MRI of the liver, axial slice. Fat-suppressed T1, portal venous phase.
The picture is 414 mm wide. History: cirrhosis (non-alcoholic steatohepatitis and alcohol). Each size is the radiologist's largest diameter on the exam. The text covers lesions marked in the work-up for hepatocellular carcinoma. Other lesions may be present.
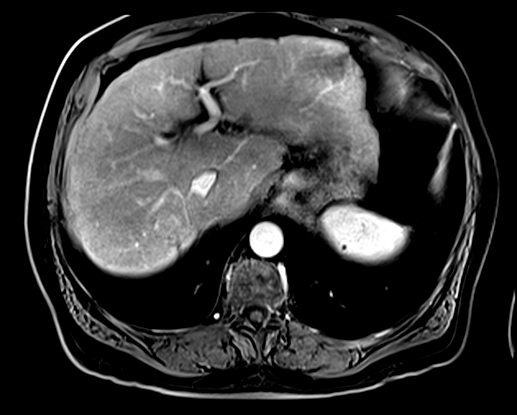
There is a nodule of 28 mm in segment 7. It has nearly the same signal as the liver in the portal venous phase and has no enhancing capsule. The radiologist also recorded washout in the portal venous phase, which is at most subtle on this image.
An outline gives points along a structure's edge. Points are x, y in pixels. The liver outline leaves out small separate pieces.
On the whole exam it was read as LR-5 (definitely HCC). Biopsy showed well differentiated hepatocellular carcinoma.
Liver outline: 300,38 334,41 355,61 362,84 363,105 376,136 375,180 361,168 347,142 320,137 312,142 294,143 279,133 254,130 228,120 228,102 210,76 208,62 204,58 193,82 196,113 186,122 166,129 160,140 163,143 174,143 197,136 220,136 237,143 271,144 280,152 280,159 276,165 260,174 233,219 222,224 207,225 178,255 163,266 149,270 115,271 94,258 77,235 67,210 67,184 79,138 89,118 123,77 153,57 166,56 179,49 203,43 289,41.